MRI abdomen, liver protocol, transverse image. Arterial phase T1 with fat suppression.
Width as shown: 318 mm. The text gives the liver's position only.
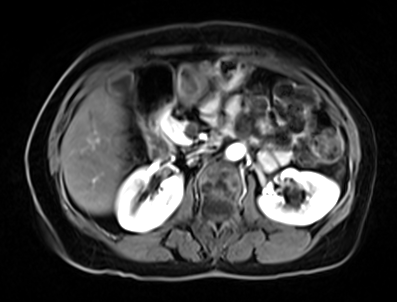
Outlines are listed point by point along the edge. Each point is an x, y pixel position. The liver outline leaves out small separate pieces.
The liver's border passes through 104,83 105,91 117,100 123,115 124,153 130,160 130,164 120,177 113,191 111,208 104,213 97,213 81,206 69,189 65,164 62,156 62,146 73,121 89,98.